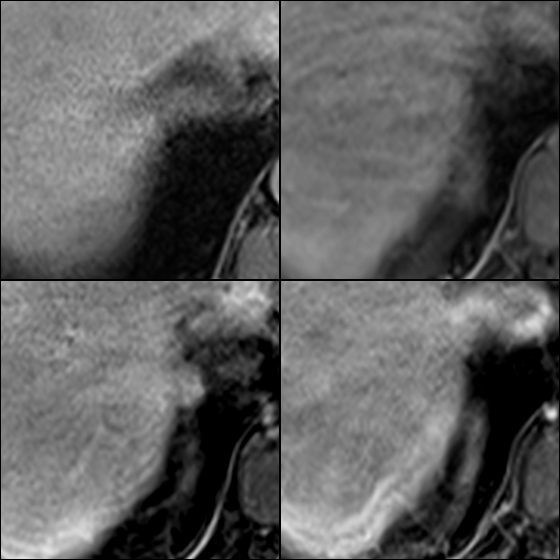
MRI abdomen, liver protocol with an extracellular gadolinium agent, a panel of four enlarged axial views of the same region.
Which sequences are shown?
Tiles from left to right. Upper row: pre-contrast T1; arterial phase. Lower row: portal venous phase; delayed phase.
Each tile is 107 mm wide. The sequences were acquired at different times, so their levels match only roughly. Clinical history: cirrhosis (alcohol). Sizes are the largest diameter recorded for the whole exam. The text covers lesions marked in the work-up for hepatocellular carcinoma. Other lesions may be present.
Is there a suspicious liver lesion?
This patient had no HCC.